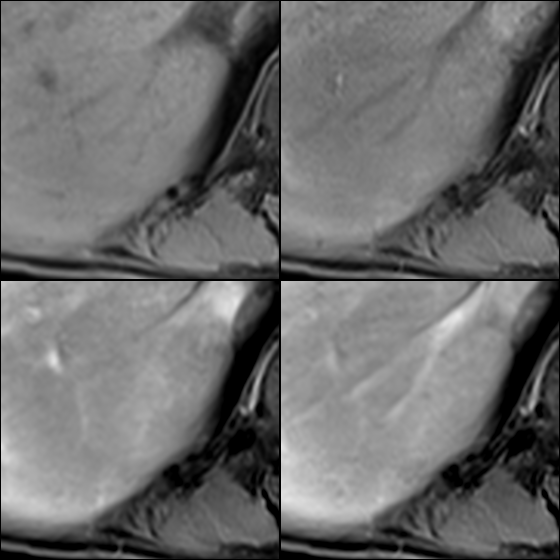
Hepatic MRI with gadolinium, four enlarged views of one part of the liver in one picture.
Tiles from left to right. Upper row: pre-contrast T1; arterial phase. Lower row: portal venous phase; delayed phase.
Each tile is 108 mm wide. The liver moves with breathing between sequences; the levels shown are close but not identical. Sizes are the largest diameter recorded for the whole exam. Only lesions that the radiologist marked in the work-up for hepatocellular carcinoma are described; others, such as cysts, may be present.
No hepatocellular carcinoma was diagnosed in this patient. The liver is cirrhotic.